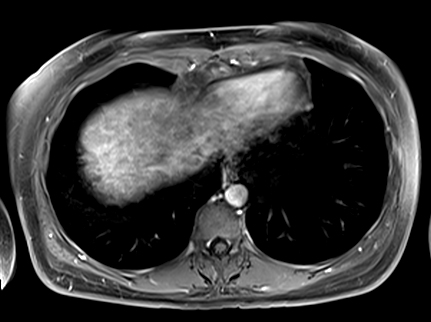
MRI of the liver, axial slice.
T1 fat-sat after contrast, delayed phase.
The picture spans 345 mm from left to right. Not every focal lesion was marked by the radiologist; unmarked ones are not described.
This image shows a 1.6 cm segment 8 observation. It has nearly the same signal as the liver in the delayed phase and has no enhancing capsule. The radiologist also recorded washout in the delayed phase, which is at most subtle on this image.
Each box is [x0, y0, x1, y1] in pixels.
Bounding box of the observation: [86, 130, 103, 146].